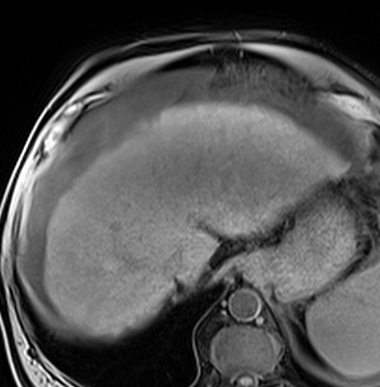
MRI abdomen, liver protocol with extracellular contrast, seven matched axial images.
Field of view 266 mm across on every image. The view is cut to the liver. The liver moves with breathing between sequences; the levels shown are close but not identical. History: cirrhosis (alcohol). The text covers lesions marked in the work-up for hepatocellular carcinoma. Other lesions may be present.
Image 1: Pre-contrast T1 with fat suppression. A 15 mm segment 7 nodule is mildly hyperintense on pre-contrast T1.
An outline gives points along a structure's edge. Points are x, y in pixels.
Outline of the nodule: 110,255 113,255 118,260 124,262 124,265 115,273 105,266 105,260.
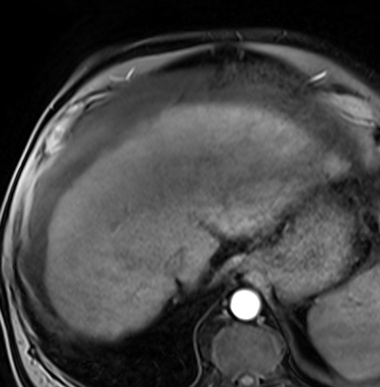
Image 2: Arterial phase T1 with fat suppression. The nodule is brighter than the liver in the arterial phase. The outline of the nodule runs through 112,259 121,259 124,262 124,268 128,271 126,277 121,277 115,273 106,273 106,264.
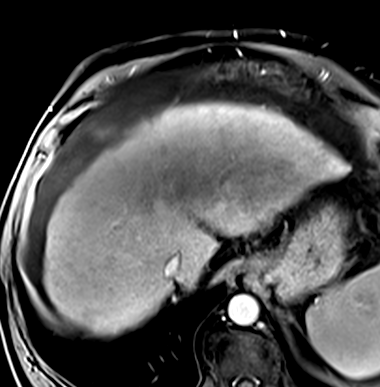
Image 3: Portal venous phase T1 with fat suppression. The nodule has nearly the same signal as the liver in the portal venous phase. Outline of the nodule: 108,256 114,256 117,259 119,263 117,268 107,269 103,266 103,260.
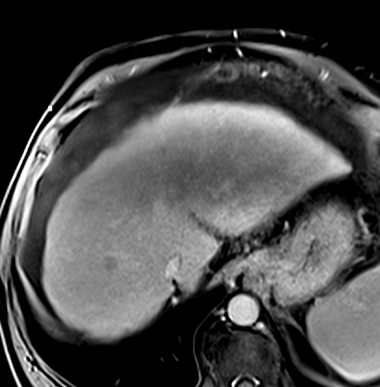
Image 4: T1 fat-sat after contrast, delayed phase. The nodule shows washout in the delayed phase. The outline of the nodule runs through 108,255 113,255 117,261 117,268 115,270 107,270 103,266 103,260.
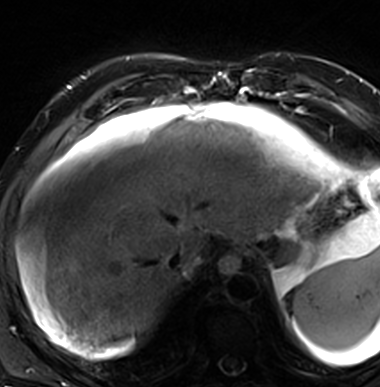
Image 5: Fat-suppressed T2. The nodule is visible on T2. The outline of the nodule runs through 115,260 118,260 123,267 121,274 119,275 113,274 108,267 110,263.
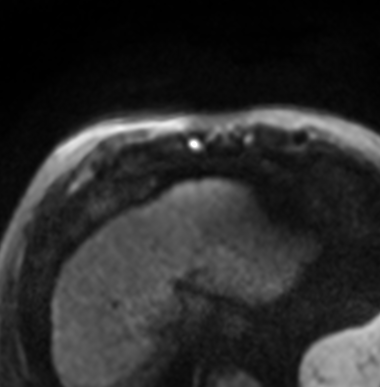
Image 6: DWI at high b-value (b = 800 s/mm²). The nodule has no correlate on high b-value diffusion.
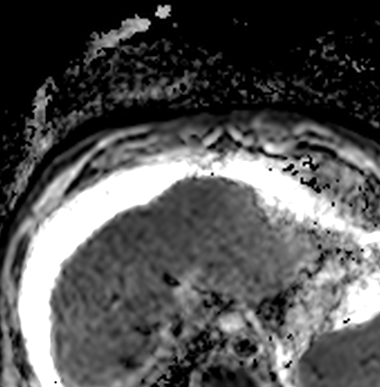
Image 7: Apparent diffusion coefficient map. The nodule is not visible on the ADC map.
Findings: An enhancing capsule in the delayed phase was recorded for this lesion. No restricted diffusion is seen.
IMPRESSION: Nodule of 15 mm in segment 7. Major LI-RADS features recorded: arterial phase hyperenhancement, washout and an enhancing capsule. LI-RADS LR-5. Biopsy: moderately differentiated hepatocellular carcinoma.